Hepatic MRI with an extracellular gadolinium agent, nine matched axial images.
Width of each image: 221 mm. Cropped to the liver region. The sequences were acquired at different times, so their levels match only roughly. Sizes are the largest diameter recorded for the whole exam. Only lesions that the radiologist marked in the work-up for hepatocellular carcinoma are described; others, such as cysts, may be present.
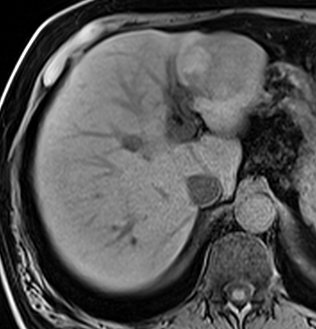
Image 1 of 9: Unenhanced T1 fat-sat. A 6.2 cm mass in segments 2 and 3 is about isointense to the liver on pre-contrast T1.
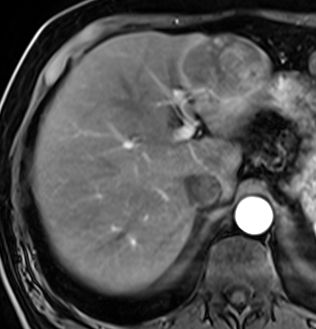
Image 2 of 9: First of three arterial acquisitions.
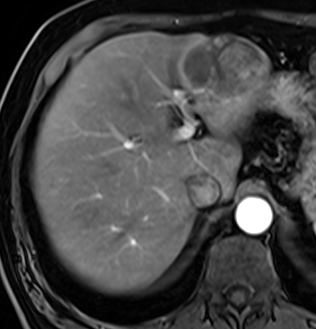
Image 3 of 9: Arterial phase, second of three in one breath-hold. The mass is darker than the liver in the arterial phase.
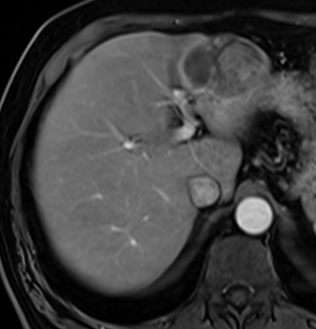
Image 4 of 9: Third of three arterial acquisitions. The mass is darker than the liver in the arterial phase.
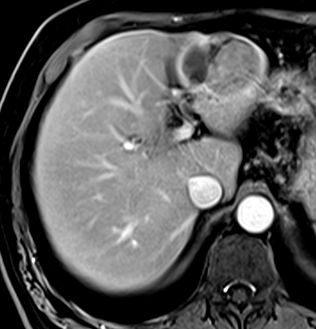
Image 5 of 9: T1 fat-sat after contrast, portal venous phase. The mass shows washout in the portal venous phase.
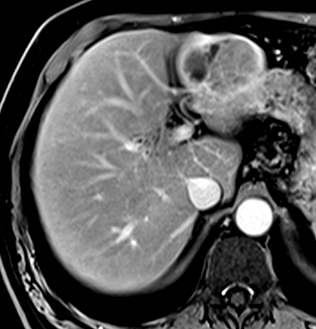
Image 6 of 9: Fat-suppressed T1, delayed phase. The mass is partly darker than the liver in the delayed phase (subtle washout) and has an enhancing capsule.
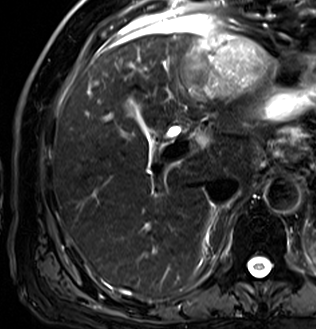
Image 7 of 9: T2 with fat suppression. The mass has high signal on T2.
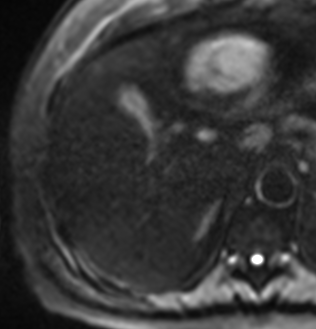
Image 8 of 9: Diffusion-weighted, high b-value (b = 600 s/mm²). The mass is markedly hyperintense on high b-value diffusion.
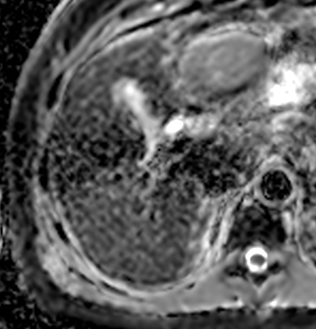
Image 9 of 9: ADC map. The mass is visible on the ADC map.
Description: Arterial phase hyperenhancement was recorded for this lesion but is not obvious on these images.
Impression: 6.2 cm mass in segments 2 and 3. Major LI-RADS features recorded: arterial phase hyperenhancement, washout and an enhancing capsule. Also recorded: mosaic architecture and necrosis. LR-5 (definitely HCC). Diagnosed as hepatocellular carcinoma on imaging.